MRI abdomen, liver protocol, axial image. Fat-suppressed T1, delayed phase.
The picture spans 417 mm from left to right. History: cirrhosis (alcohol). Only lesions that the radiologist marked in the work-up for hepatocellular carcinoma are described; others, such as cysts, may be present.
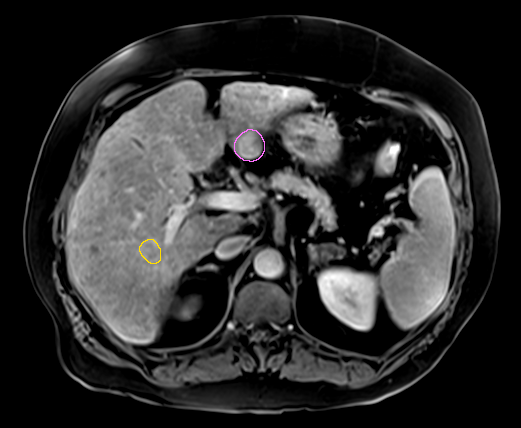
There is a 1.7 cm nodule in segment 6. It is about isointense to the liver in the delayed phase and has an enhancing capsule. Washout in the delayed phase was recorded for this lesion and is subtle at most on this image. There is a 2.5 cm nodule in segment 3. It is brighter than the liver in the delayed phase. The radiologist also recorded an enhancing capsule in the delayed phase. Washout in the delayed phase was recorded for this lesion but is not obvious on this image.
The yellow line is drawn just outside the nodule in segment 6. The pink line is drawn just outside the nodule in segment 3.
Whole exam. The nodule in segment 6: LR-5, HCC by imaging. The nodule in segment 3: LR-5, HCC by imaging.